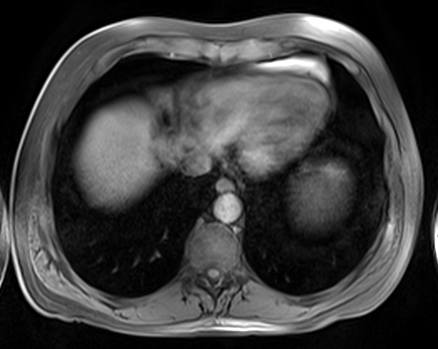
MRI of the liver, fat-suppressed T1 before contrast, series of seven axial images through the liver, cranial to caudal.
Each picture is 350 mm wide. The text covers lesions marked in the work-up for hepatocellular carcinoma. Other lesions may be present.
Image 1
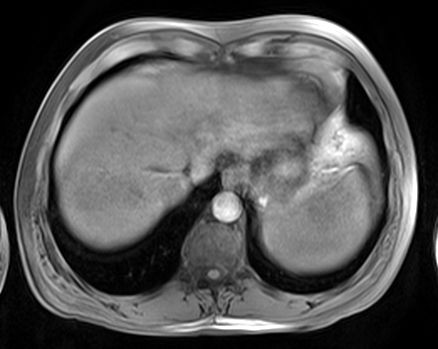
Image 2: A 32 mm segment VII observation is darker than the liver on pre-contrast T1.
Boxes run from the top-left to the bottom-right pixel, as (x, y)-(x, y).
Bounding box of the observation: (161, 180)-(187, 204).
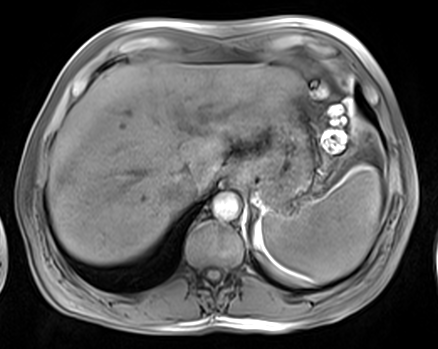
Image 3: The observation is seen again. The observation lies within (154, 176)-(195, 209).
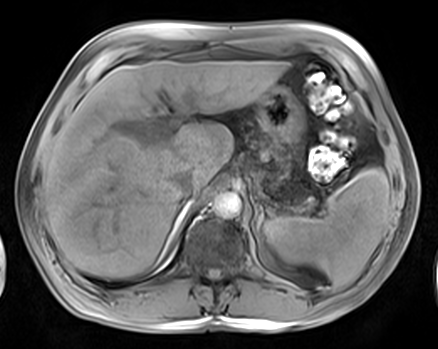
Image 4
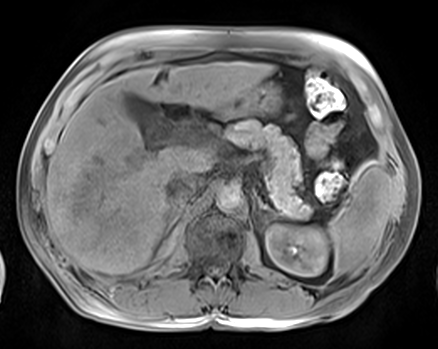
Image 5
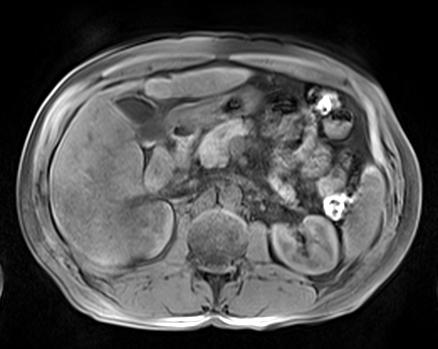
Image 6
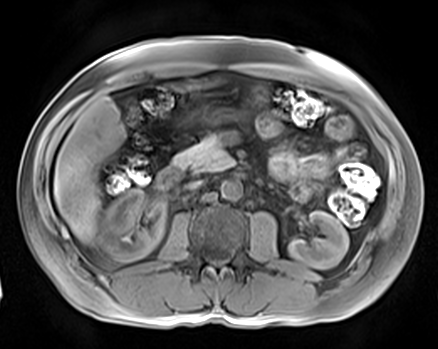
Image 7
One lesion marked on this exam: observation of 32 mm in segment VII, LR-5, biopsy-proven HCC. Single tumor, early stage by the Barcelona criteria. The liver is cirrhotic. Background liver as recorded for the exam: moderate cirrhotic distortion.